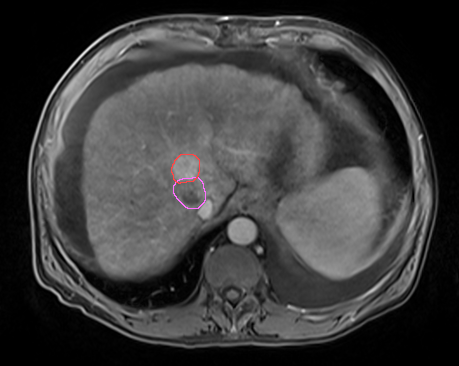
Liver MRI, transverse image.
Arterial phase T1 with fat suppression.
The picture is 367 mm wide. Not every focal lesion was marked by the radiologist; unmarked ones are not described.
There is a 2.4 cm nodule in segment VIII. It is brighter than the liver in the arterial phase. Nodule of 2.8 cm in segment VIII. It has nearly the same signal as the liver in the arterial phase. Arterial phase hyperenhancement was recorded for this lesion but is not obvious on this image.
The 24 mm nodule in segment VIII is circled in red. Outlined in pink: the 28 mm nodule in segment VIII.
Whole exam. The 24 mm nodule in segment VIII: LR-5, biopsy-proven HCC. The 28 mm nodule in segment VIII: LR-5, biopsy-proven HCC.